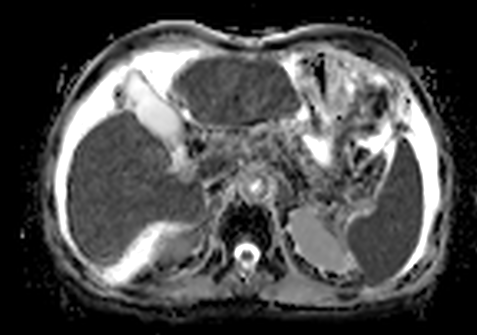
Liver MRI, axial image.
ADC map.
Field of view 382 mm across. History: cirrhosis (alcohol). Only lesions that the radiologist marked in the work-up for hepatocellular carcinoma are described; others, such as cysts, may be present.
Impression: This patient had no HCC.